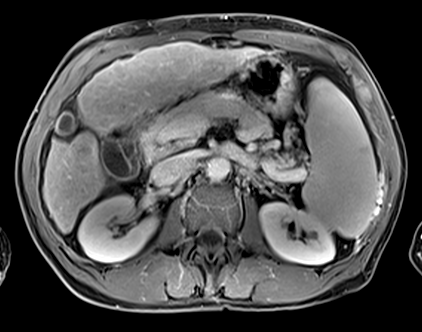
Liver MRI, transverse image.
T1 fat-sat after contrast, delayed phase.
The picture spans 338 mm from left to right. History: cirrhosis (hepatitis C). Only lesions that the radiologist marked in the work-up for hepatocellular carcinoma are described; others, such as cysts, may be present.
Findings: 29 mm segment 5 nodule. It is darker than the liver in the delayed phase (washout). The radiologist also recorded an enhancing capsule in the delayed phase.
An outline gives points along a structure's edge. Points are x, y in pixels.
Outline of the nodule: 85,133 92,135 96,144 95,156 88,161 84,159 75,159 69,153 69,146 71,142.
IMPRESSION: With all sequences, the radiologist's category is LR-5 (definitely HCC). Tissue diagnosis: well differentiated HCC.